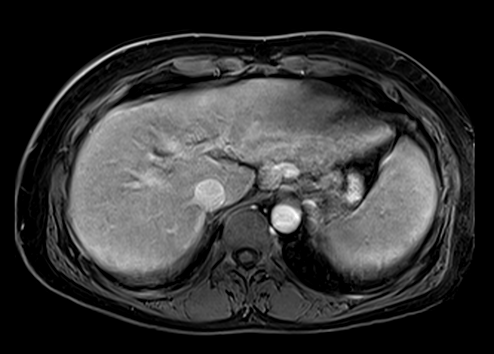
Hepatic MRI, transverse image.
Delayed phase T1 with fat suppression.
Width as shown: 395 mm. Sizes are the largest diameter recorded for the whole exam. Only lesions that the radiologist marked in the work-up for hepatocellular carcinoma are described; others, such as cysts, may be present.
{"findings": "This image shows a 37 mm segment 2 lesion. It is brighter than the liver in the delayed phase and shows no capsule. Washout in the delayed phase was recorded for this lesion but is not obvious on this image.", "impression": "On the whole exam it was read as LR-5 (definitely HCC). HCC by imaging criteria."}